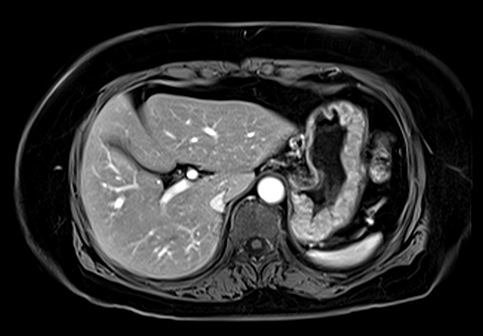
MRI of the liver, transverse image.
Fat-suppressed T1, portal venous phase.
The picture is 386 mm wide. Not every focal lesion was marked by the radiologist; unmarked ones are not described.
IMPRESSION: No hepatocellular carcinoma was diagnosed in this patient. Chronic liver disease without cirrhosis.
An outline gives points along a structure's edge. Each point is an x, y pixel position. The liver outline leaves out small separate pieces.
Liver outline: 156,96 182,97 200,102 247,103 266,111 289,126 288,133 249,170 248,172 252,175 252,180 244,189 236,196 228,199 225,198 227,191 225,189 219,190 208,200 208,205 214,209 218,218 217,234 215,236 212,254 197,269 194,269 191,272 181,273 179,275 153,275 132,267 114,255 101,241 90,218 83,195 84,153 86,151 86,145 89,140 90,133 95,128 95,124 99,117 109,105 118,99 126,97 128,98 129,104 138,123 142,127 145,127 147,125 147,121 144,114 144,106 150,99.